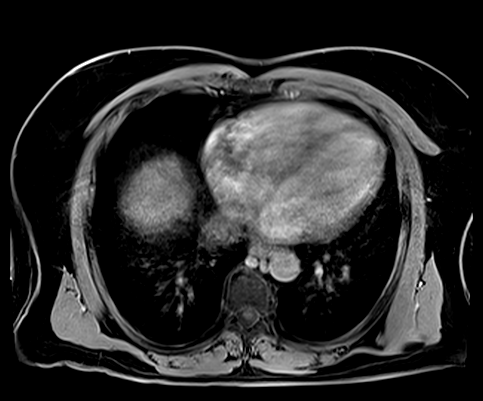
MRI abdomen, liver protocol, delayed phase T1 with fat suppression, series of seven axial images through the liver, cranial to caudal.
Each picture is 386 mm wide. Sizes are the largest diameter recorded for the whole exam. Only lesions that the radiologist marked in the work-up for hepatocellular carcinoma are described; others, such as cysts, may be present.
Image 1
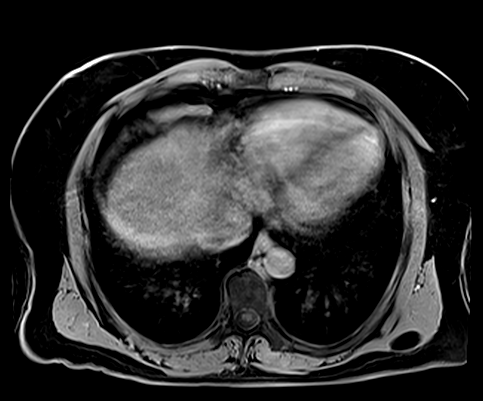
Image 2
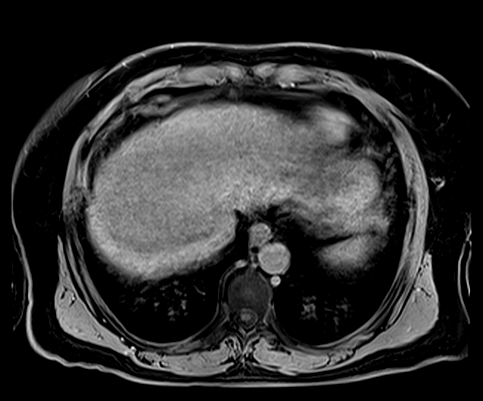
Image 3
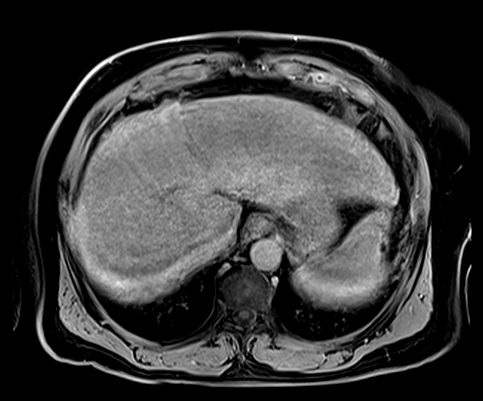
Image 4
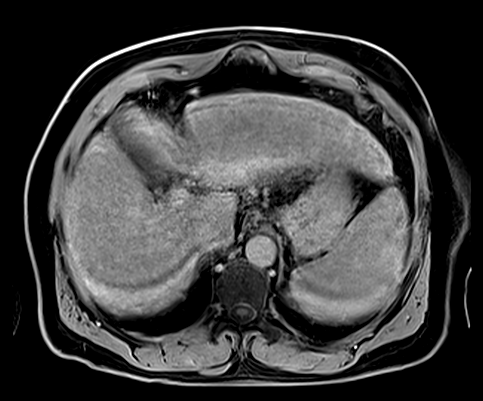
Image 5
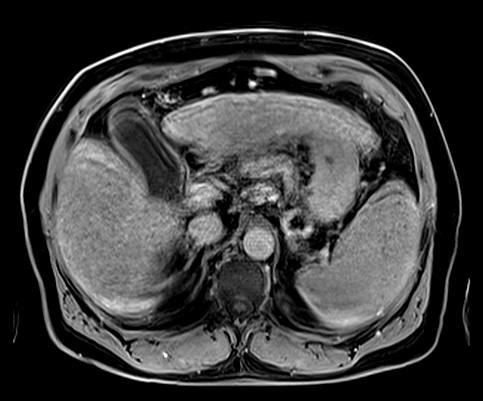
Image 6
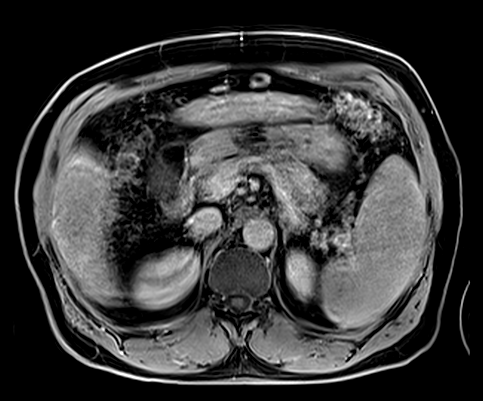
Image 7
Impression: No hepatocellular carcinoma was diagnosed in this patient. The liver is cirrhotic.